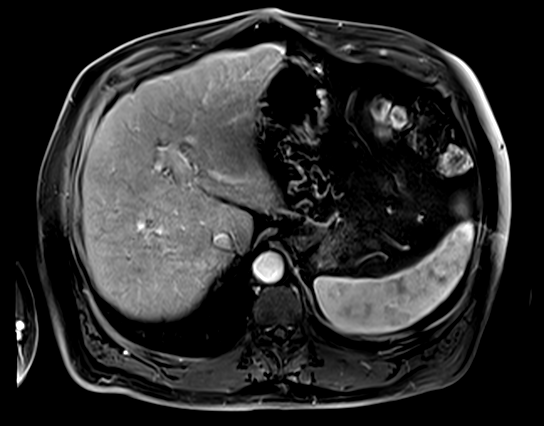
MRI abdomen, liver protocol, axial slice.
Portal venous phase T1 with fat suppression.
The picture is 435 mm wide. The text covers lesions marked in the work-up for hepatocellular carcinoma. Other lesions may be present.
Impression: No hepatocellular carcinoma was diagnosed in this patient. Known cirrhosis.